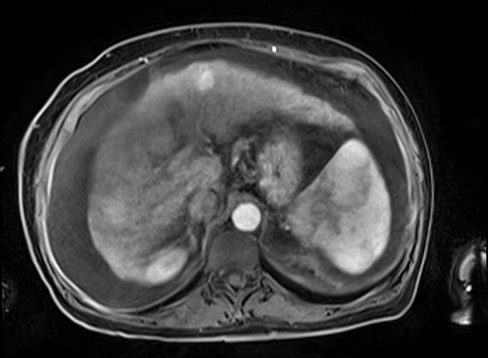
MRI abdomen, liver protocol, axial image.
Fat-suppressed T1, arterial phase.
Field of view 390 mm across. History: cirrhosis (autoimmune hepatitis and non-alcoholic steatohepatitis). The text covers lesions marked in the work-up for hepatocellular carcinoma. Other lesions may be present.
Description: This image shows a 15 mm segment 6 lesion. It shows arterial phase hyperenhancement. This slice passes off its center. This image shows an 18 mm segment 3 lesion. It is hyperenhancing in the arterial phase.
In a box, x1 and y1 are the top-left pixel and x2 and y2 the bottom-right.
Bounding box of the lesion in segment 6: x1=112 y1=208 x2=122 y2=220. Bounding box of the lesion in segment 3: x1=198 y1=70 x2=212 y2=89.
Impression: Whole exam. The lesion in segment 6: LR-5, HCC by imaging. The lesion in segment 3: LR-5, HCC by imaging.